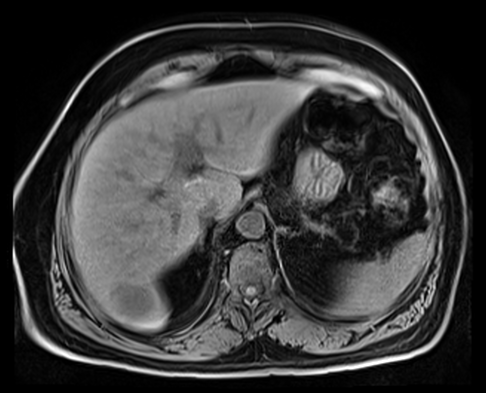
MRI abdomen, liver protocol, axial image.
Unenhanced T1 fat-sat.
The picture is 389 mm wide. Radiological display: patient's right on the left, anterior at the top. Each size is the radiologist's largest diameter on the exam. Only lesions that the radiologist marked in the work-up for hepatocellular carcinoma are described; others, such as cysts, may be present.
Findings: A lesion of 50 mm in segments 6 and 7 is seen. It is hypointense on pre-contrast T1.
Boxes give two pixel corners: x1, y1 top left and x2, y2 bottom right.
The lesion lies within x1=114 y1=286 x2=157 y2=324.
Summary: With all sequences, the radiologist's category is LR-5 (definitely HCC). HCC by imaging criteria.